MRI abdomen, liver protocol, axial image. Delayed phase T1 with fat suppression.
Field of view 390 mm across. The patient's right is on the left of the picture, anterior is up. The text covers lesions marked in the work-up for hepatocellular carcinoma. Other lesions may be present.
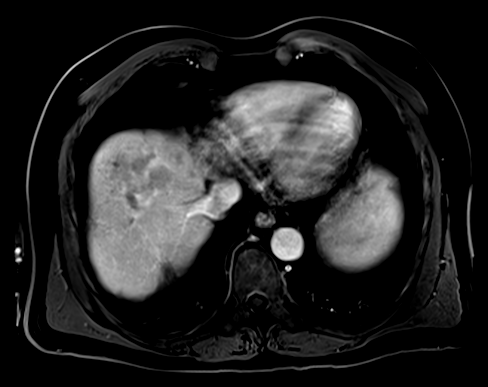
Findings: This image shows a 70 mm segment 8 lesion. It washes out in the delayed phase and is bordered by an enhancing capsule.
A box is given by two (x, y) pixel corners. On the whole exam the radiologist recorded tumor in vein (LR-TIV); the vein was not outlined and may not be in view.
The lesion lies within (99, 142)-(172, 216).